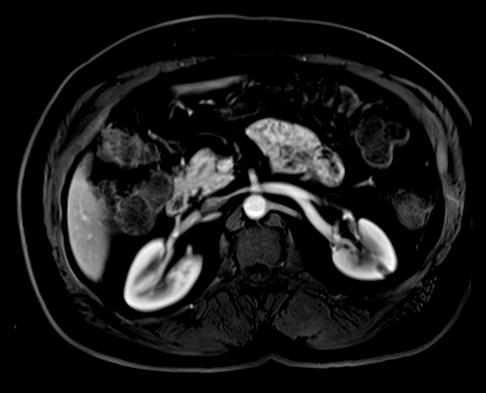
MRI abdomen, liver protocol, axial slice.
Fat-suppressed T1, portal venous phase.
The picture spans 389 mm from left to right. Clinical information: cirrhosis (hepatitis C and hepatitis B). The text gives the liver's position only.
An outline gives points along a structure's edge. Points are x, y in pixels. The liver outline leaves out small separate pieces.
Liver outline: (80, 169) (83, 177) (89, 184) (102, 219) (108, 224) (107, 242) (98, 278) (92, 278) (81, 269) (74, 253) (71, 230) (68, 224) (69, 193) (71, 191) (72, 181). A separate part of the liver in this plane: (233, 77) (239, 77) (225, 85) (196, 89) (194, 91) (183, 92) (181, 94) (178, 94) (174, 88) (178, 86) (206, 83) (209, 81) (221, 81).